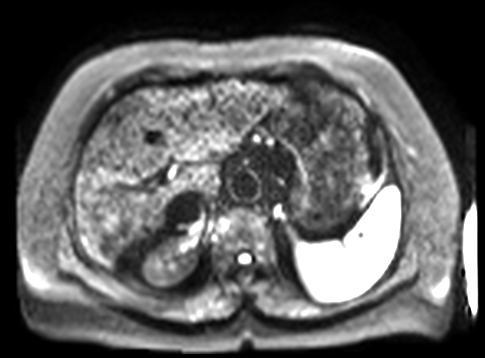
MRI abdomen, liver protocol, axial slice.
Diffusion-weighted, high b-value, b800.
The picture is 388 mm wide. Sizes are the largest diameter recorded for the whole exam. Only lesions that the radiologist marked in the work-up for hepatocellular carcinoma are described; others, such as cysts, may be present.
This image shows a mass of 30 mm in segment V. It is hyperintense on high b-value diffusion. This slice passes off its center.
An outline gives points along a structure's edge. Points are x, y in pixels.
Outline of the mass: 114,207 118,208 118,222 115,225 114,232 107,232 103,225 103,221 113,211. On the whole exam it was read as LR-5 (definitely HCC). Biopsy: well differentiated hepatocellular carcinoma.